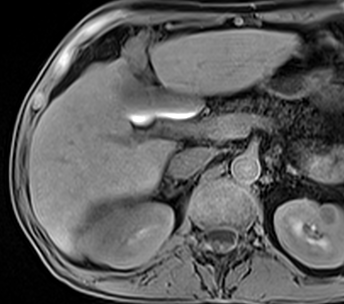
MRI of the liver with extracellular contrast, one level of the liver on eight sequences.
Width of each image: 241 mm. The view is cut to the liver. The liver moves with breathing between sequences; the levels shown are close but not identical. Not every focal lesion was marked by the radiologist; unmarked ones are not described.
Image 1 of 8: Unenhanced T1 fat-sat. The observation of 10 mm in segment 6 is not visible on pre-contrast T1.
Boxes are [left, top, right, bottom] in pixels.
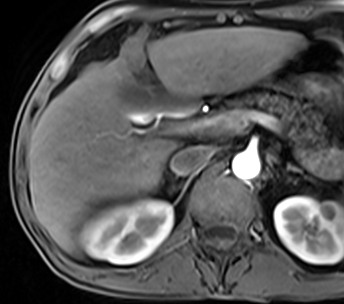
Image 2 of 8: First of three arterial acquisitions. The observation cannot be told from the liver in the arterial phase.
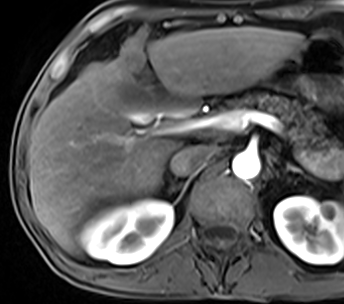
Image 3 of 8: Arterial phase, second of three in one breath-hold. The observation has no correlate in the arterial phase.
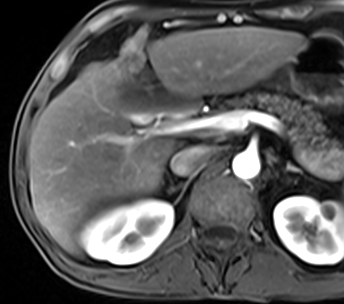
Image 4 of 8: Third of three arterial acquisitions. The observation is not visible in the arterial phase.
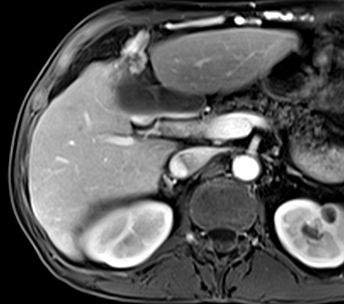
Image 5 of 8: Fat-suppressed T1, portal venous phase. The observation is not visible in the portal venous phase.
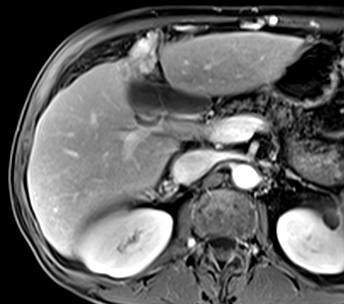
Image 6 of 8: Delayed phase T1 with fat suppression. The observation cannot be told from the liver in the delayed phase.
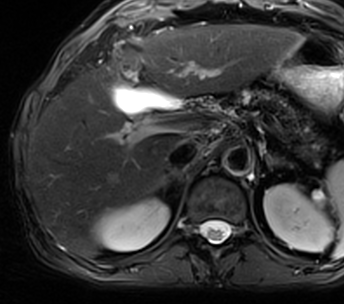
Image 7 of 8: Fat-suppressed T2. The observation is brighter than the liver on T2. Position of the observation: [108, 173, 119, 182].
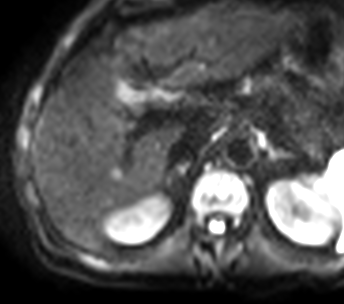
Image 8 of 8: DWI at high b-value (b = 800 s/mm²). The observation has high signal on high b-value diffusion. Position of the observation: [111, 170, 121, 179].
LR-4, probably HCC. The major features alone give LR-3; ancillary features allow a step up to LR-4. The radiologist's working diagnosis was a dysplastic nodule.